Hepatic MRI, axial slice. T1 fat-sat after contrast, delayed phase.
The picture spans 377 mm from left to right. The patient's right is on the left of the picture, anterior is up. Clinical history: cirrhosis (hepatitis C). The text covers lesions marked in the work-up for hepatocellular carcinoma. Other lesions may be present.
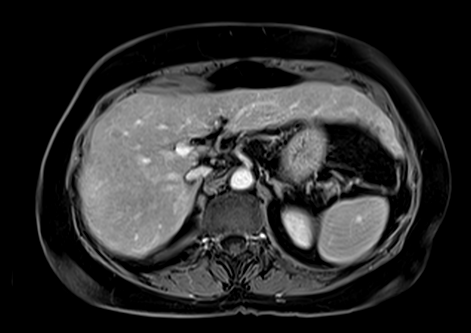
There is a 1.6 cm segment 8 lesion. It does not wash out in the delayed phase and is bordered by an enhancing capsule.
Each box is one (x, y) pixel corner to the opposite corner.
Position of the lesion: (146, 167) to (159, 180).